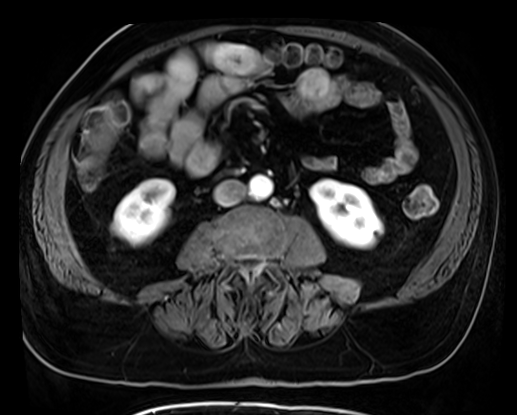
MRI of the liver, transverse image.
T1 fat-sat after contrast, arterial phase.
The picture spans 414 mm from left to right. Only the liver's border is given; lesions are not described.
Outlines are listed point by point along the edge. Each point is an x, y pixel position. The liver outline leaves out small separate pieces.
The outline of the liver runs through 104,124 113,127 117,132 117,136 115,142 108,151 95,152 93,149 94,140 100,126.